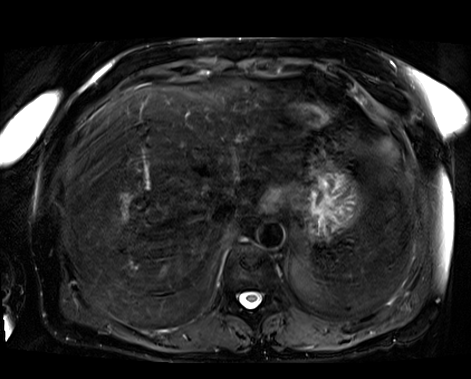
Liver MRI, T2 with fat suppression, series of seven axial images through the liver, cranial to caudal.
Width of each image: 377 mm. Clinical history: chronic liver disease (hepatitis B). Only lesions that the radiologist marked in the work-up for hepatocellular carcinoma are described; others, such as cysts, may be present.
Image 1 of 7
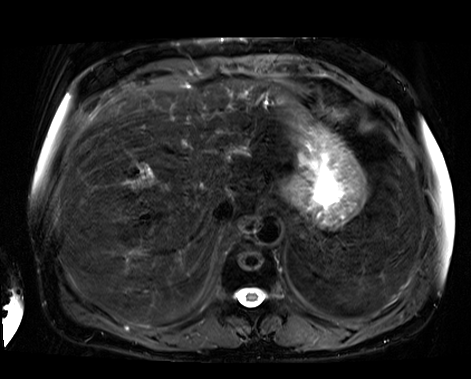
Image 2 of 7
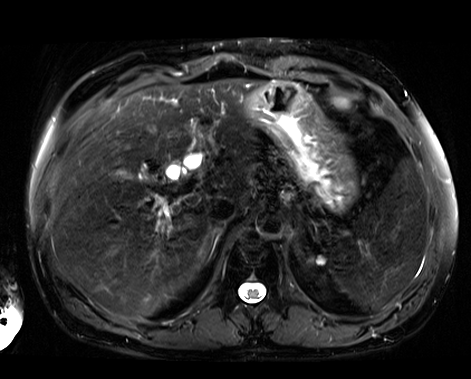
Image 3 of 7
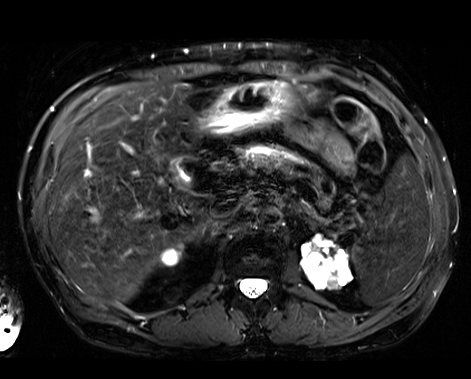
Image 4 of 7
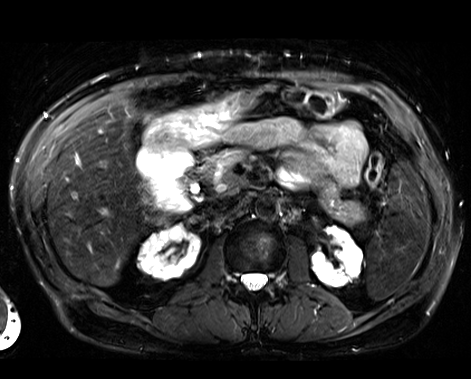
Image 5 of 7
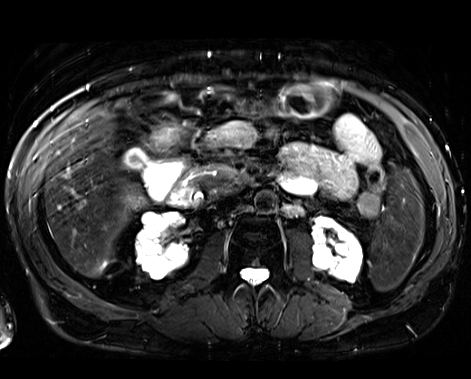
Image 6 of 7
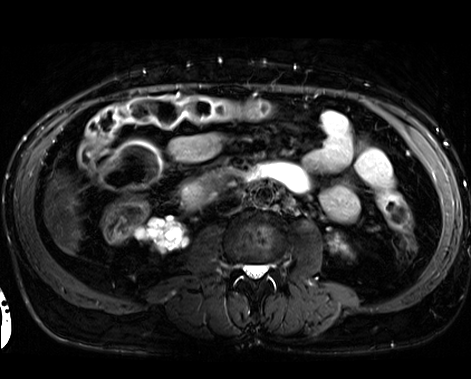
Image 7 of 7
{"impression": "No hepatocellular carcinoma was diagnosed in this patient."}